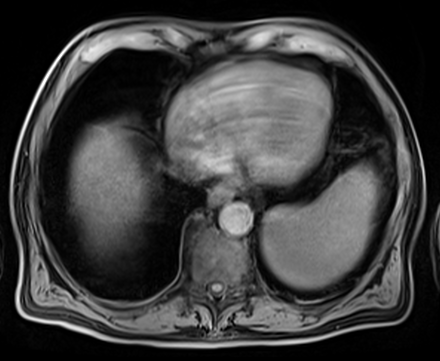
MRI abdomen, liver protocol, pre-contrast T1 with fat suppression, series of seven axial images through the liver, cranial to caudal.
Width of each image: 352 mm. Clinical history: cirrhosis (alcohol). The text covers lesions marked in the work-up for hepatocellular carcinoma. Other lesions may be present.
Image 1
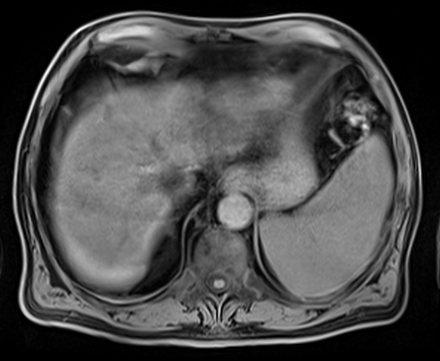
Image 2
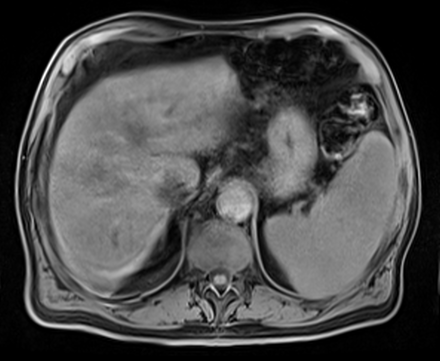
Image 3
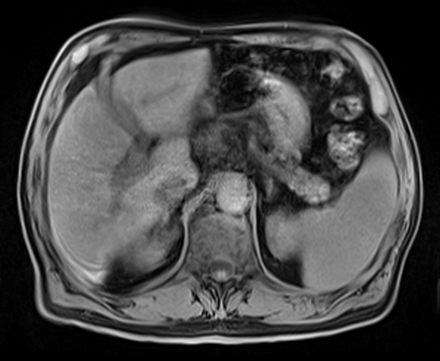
Image 4
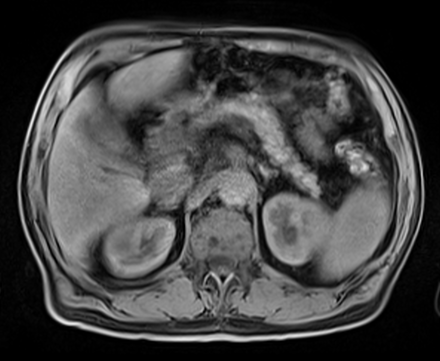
Image 5
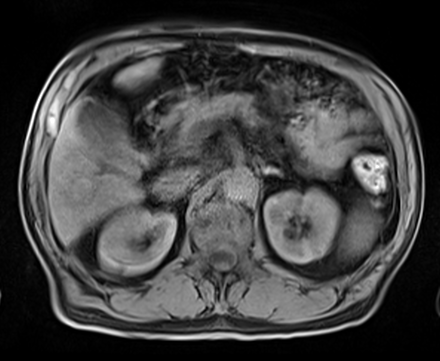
Image 6: A 30 mm segment V lesion is about isointense to the liver on pre-contrast T1.
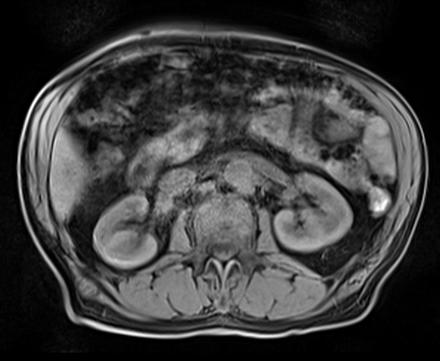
Image 7
{"findings": "The 9 mm lesion in segment VIII is not visible on pre-contrast T1.", "impression": "Two lesions marked on this exam: 30 mm segment V lesion, LR-5, HCC by imaging; 9 mm segment VIII lesion, LR-4, presumed dysplastic nodule. Multiple tumors, early stage by the Barcelona criteria. Background liver as recorded for the exam: extensive cirrhotic distortion and varices as a sign of portal hypertension."}